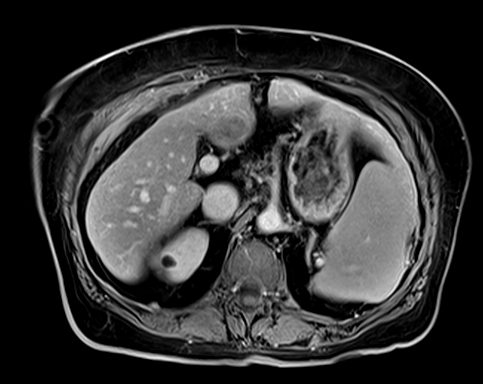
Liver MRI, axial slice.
T1 fat-sat after contrast, delayed phase.
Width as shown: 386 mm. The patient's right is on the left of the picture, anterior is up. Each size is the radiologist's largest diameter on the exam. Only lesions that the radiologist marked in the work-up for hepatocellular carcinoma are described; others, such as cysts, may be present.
{"findings": "This image shows a 44 mm lesion in segment IV. It washes out in the delayed phase. It is cut away from its widest part here. An enhancing capsule in the delayed phase was recorded for this lesion."}